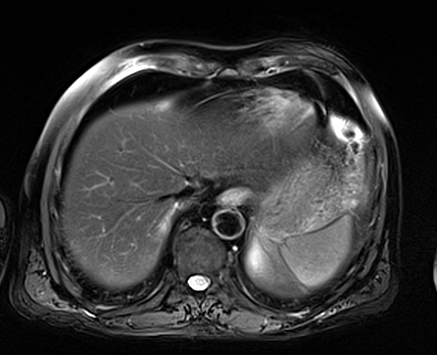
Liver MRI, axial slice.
T2 with fat suppression.
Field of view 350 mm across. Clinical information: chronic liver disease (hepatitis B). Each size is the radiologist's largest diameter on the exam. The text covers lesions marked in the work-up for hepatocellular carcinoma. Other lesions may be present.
- Impression: No HCC was found on this exam.
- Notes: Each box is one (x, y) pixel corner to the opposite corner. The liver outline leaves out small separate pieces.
Bounding box of the liver: (68, 109) to (284, 285).